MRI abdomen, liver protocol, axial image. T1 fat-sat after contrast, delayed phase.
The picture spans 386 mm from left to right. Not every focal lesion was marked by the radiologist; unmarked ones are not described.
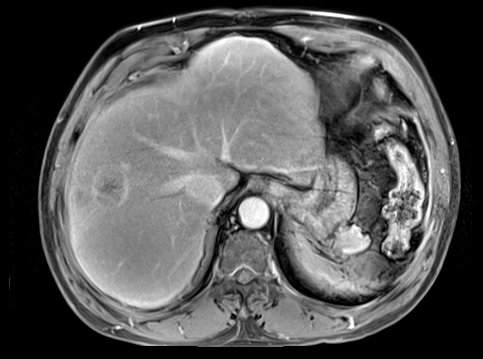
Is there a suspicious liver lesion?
There is a 2.1 cm segment 8 nodule. It washes out in the delayed phase. The radiologist also recorded an enhancing capsule in the delayed phase. Mass of 3.7 cm in segment 8. It washes out in the delayed phase and is bordered by an enhancing capsule.
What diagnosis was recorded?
Whole exam. The 21 mm nodule in segment 8: LR-5, HCC by imaging. The 37 mm mass in segment 8: LR-5, biopsy-proven HCC.